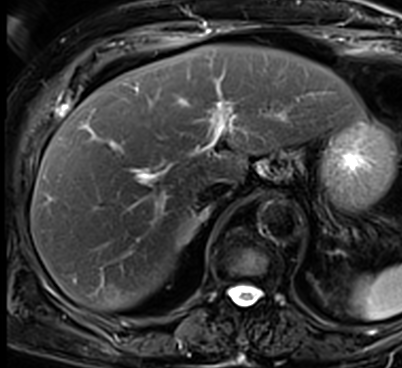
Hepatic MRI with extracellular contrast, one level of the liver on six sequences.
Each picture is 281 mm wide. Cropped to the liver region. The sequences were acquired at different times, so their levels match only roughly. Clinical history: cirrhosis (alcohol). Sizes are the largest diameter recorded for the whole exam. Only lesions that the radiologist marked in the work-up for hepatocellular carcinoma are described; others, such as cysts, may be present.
1. T2 with fat suppression. A 16 mm lesion in segment 7 is hyperintense on T2.
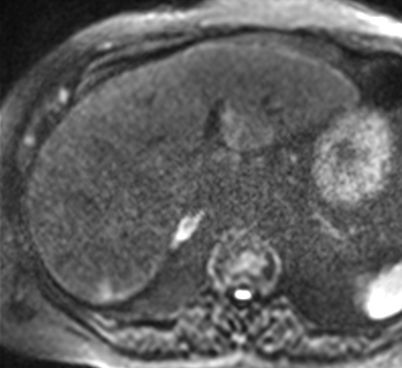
2. Diffusion-weighted, high b-value (b = 800 s/mm²). The lesion has high signal on high b-value diffusion.
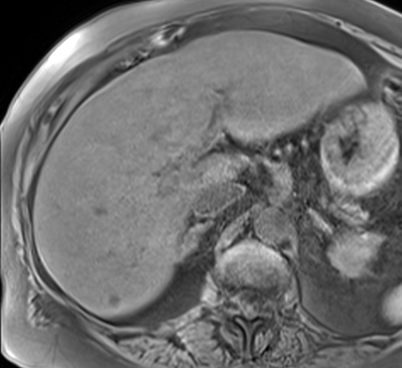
3. Unenhanced T1 fat-sat. The lesion is visible on pre-contrast T1.
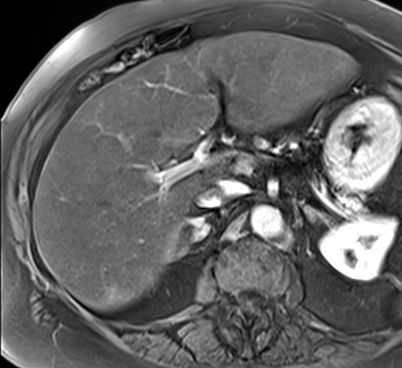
4. Fat-suppressed T1, arterial phase. The lesion enhances more than the liver in the arterial phase.
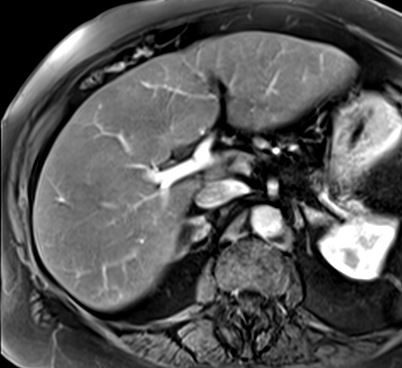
5. Fat-suppressed T1, portal venous phase. The lesion has nearly the same signal as the liver in the portal venous phase and has an enhancing capsule.
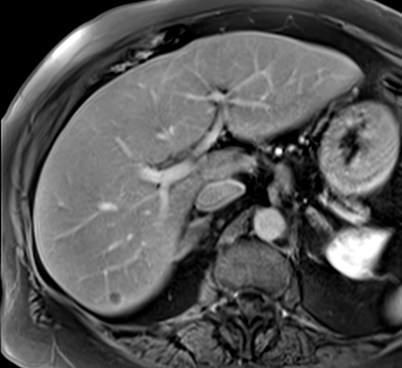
6. Delayed phase T1 with fat suppression. The lesion is darker than the liver in the delayed phase (washout) and has an enhancing capsule.
Conclusion: 16 mm lesion in segment 7. Also recorded: fat in the lesion. LR-5, definitely HCC. HCC by imaging criteria.